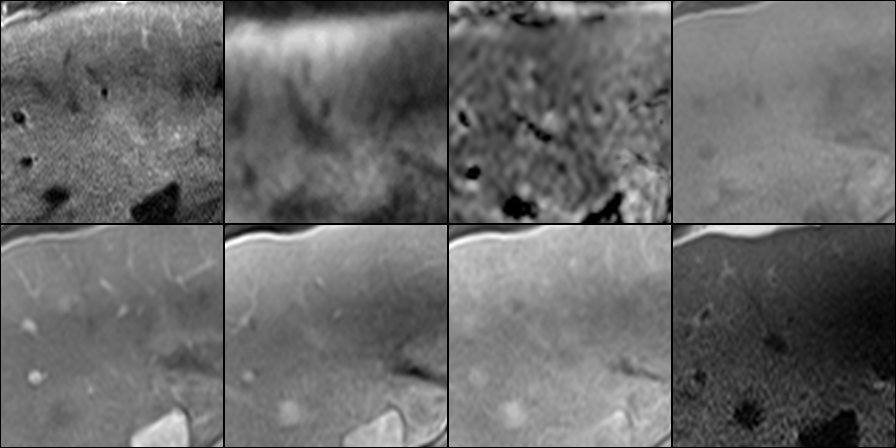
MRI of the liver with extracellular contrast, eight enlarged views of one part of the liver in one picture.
Tiles from left to right. Upper row: fat-suppressed T2; high-b DWI; ADC map; pre-contrast T1. Lower row: arterial phase; portal venous phase; delayed phase; T2 HASTE.
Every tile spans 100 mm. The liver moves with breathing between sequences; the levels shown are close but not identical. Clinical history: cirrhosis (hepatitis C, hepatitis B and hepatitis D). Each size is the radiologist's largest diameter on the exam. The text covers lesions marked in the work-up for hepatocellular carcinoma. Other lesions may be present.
Reading: This image shows a lesion of 12 mm in segment 4. It is hyperintense in the arterial phase. It shows subtle washout in the portal venous phase. It shows washout in the delayed phase. It has no correlate on T2, on high b-value diffusion, on the ADC map or on pre-contrast T1. An enhancing capsule was recorded for this lesion. No restricted diffusion is seen.
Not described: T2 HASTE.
Impression: 12 mm lesion in segment 4. Major LI-RADS features recorded: arterial phase hyperenhancement, washout and an enhancing capsule. LI-RADS category LR-5 (definitely HCC). HCC by imaging criteria.